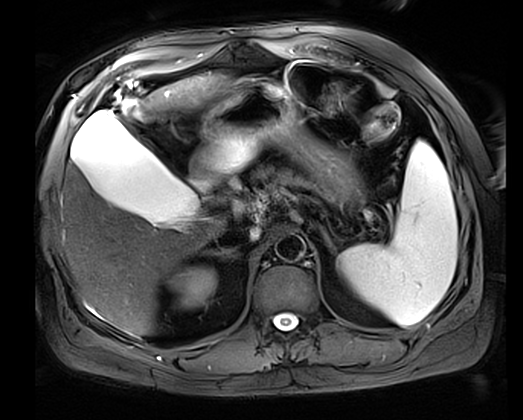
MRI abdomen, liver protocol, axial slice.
T2 with fat suppression.
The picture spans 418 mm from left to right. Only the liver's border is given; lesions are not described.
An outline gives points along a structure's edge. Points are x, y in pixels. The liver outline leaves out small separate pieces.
The outline of the liver runs through 69,165 71,165 83,177 91,196 96,201 130,215 146,227 165,230 167,232 182,232 185,235 191,230 198,229 200,227 217,227 217,229 196,249 183,258 179,263 170,267 161,274 156,287 155,325 158,328 157,333 144,333 142,331 121,327 115,324 90,301 90,297 76,283 72,270 69,266 69,258 66,251 66,185. A separate part of the liver in this plane: 217,70 230,70 232,72 231,80 226,84 219,95 211,98 195,109 186,109 184,107 160,107 150,110 145,109 145,101 147,101 154,92 173,84 179,84 196,76 215,72.